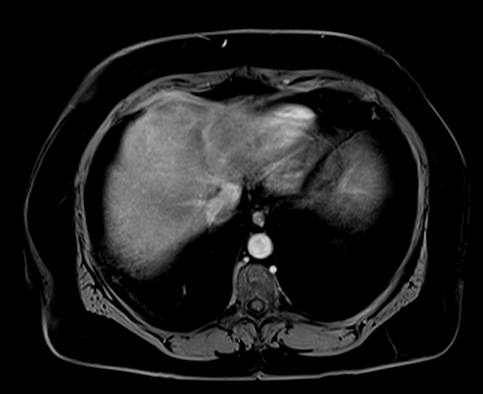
MRI of the liver, portal venous phase T1 with fat suppression, seven axial slices through the liver from superior to inferior.
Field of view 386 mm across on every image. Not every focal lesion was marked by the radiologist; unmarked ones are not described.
Image 1 of 7
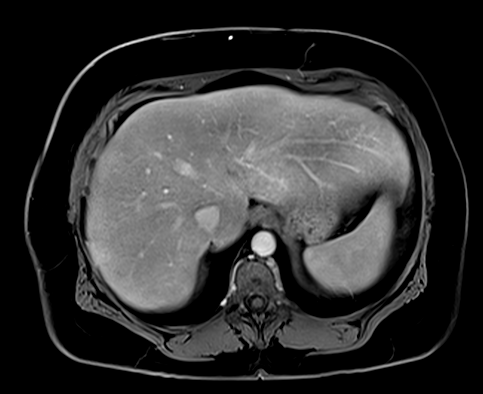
Image 2 of 7
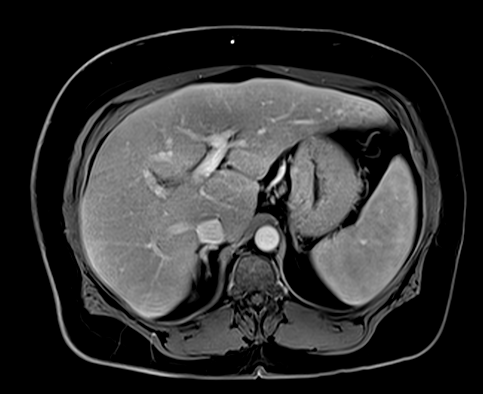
Image 3 of 7
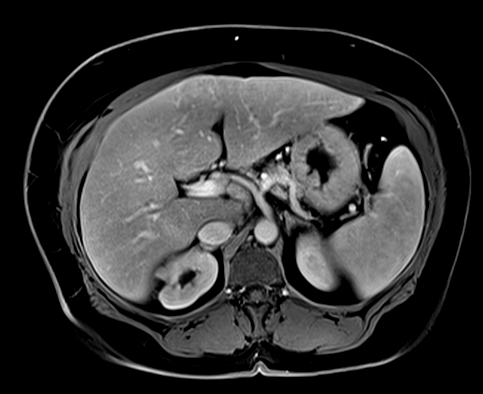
Image 4 of 7
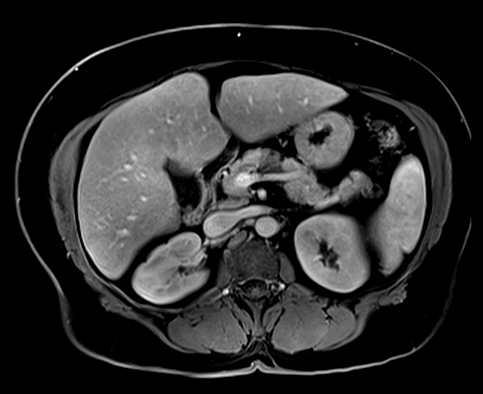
Image 5 of 7
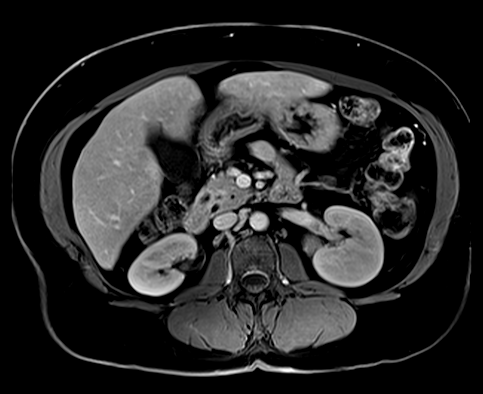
Image 6 of 7
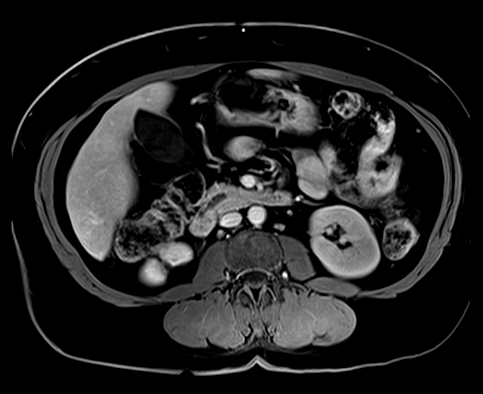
Image 7 of 7
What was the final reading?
This patient had no HCC. Known cirrhosis.